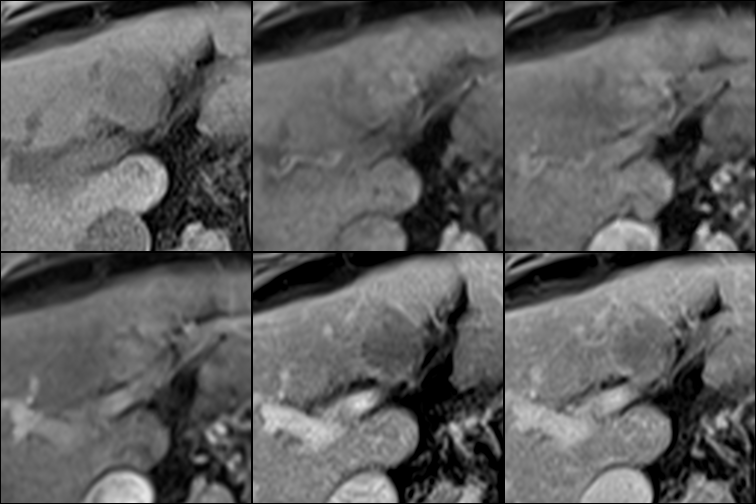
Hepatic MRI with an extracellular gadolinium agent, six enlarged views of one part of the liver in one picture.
Tiles from left to right. Upper row: pre-contrast T1; arterial phase, first of three in one breath-hold; arterial phase, second of three in one breath-hold. Lower row: arterial phase, third of three in one breath-hold; portal venous phase; delayed phase.
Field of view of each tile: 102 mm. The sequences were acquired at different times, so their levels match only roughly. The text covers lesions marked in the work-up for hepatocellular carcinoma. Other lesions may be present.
A 4.4 cm lesion in segment 4 is seen. It has low signal on pre-contrast T1. It shows arterial phase hyperenhancement. It washes out in the portal venous phase. It is darker than the liver in the delayed phase (washout). The radiologist also recorded an enhancing capsule.
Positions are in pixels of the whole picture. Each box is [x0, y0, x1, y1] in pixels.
On the third arterial phase tile, the lesion lies within [100, 304, 179, 379]. Major features: arterial phase hyperenhancement, washout and an enhancing capsule. Also recorded: fat in the lesion. LI-RADS category LR-5 (definitely HCC). Diagnosed as hepatocellular carcinoma on imaging.